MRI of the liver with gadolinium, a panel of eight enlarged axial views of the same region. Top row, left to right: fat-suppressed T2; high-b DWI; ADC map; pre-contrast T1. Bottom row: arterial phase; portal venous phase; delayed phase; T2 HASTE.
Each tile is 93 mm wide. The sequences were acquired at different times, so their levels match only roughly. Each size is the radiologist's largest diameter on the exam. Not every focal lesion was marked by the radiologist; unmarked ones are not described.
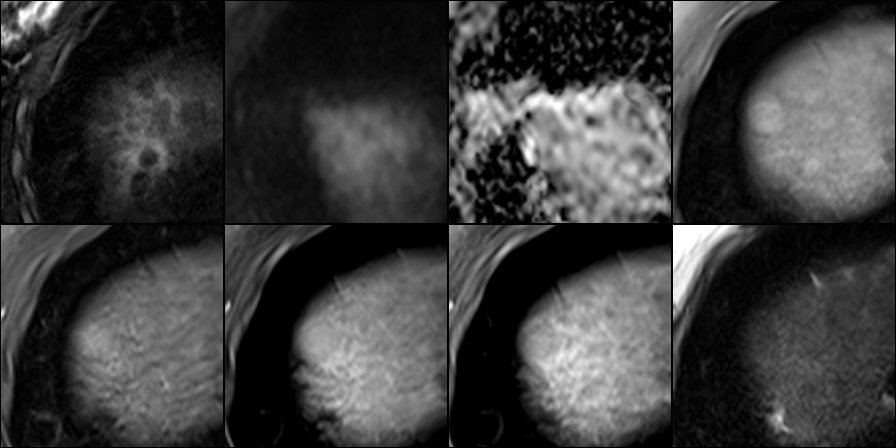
This image shows a nodule of 16 mm in segment 8. It is mildly hyperintense on pre-contrast T1. It is brighter than the liver in the arterial phase. It is darker than the liver in the delayed phase (washout) and has no enhancing capsule. It cannot be told from the liver on high b-value diffusion or in the portal venous phase.
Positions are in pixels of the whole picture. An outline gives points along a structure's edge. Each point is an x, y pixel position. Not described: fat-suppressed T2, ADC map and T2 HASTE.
On the arterial phase tile, the outline of the nodule runs through (87, 330) (104, 330) (110, 333) (110, 345) (104, 353) (90, 356) (78, 347) (81, 333). Major LI-RADS features recorded: arterial phase hyperenhancement and washout. LR-5, definitely HCC. HCC by imaging criteria.